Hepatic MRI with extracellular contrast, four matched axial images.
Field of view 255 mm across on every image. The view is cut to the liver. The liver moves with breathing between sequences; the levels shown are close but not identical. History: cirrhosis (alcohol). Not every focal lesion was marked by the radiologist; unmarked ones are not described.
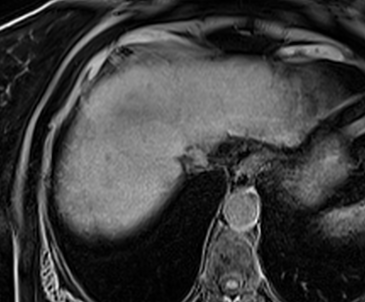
(1/4) Pre-contrast T1 with fat suppression.
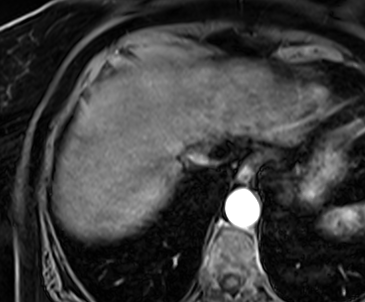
(2/4) Fat-suppressed T1, arterial phase.
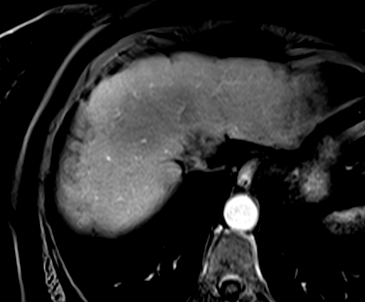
(3/4) Fat-suppressed T1, portal venous phase.
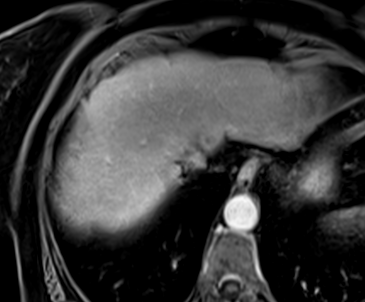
(4/4) Delayed phase T1 with fat suppression.
{"impression": "No hepatocellular carcinoma was diagnosed in this patient."}